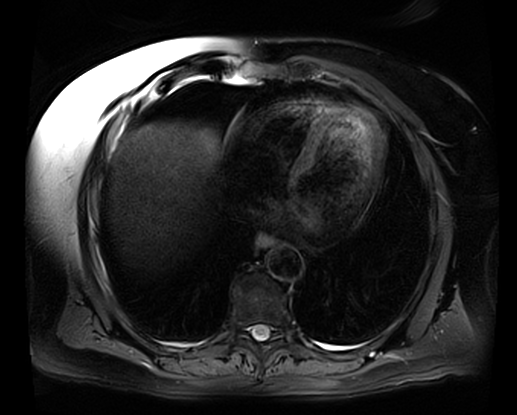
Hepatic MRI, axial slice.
T2 fat-sat.
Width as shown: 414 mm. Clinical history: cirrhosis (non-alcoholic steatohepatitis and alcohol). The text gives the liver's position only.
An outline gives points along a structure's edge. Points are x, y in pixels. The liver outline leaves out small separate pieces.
The outline of the liver runs through 161,126 189,126 192,128 202,128 206,134 207,145 213,152 213,159 215,161 215,178 209,184 201,198 200,211 202,227 204,230 195,244 171,263 156,269 145,269 137,266 133,262 124,250 121,242 114,215 114,177 118,160 127,142 141,131.